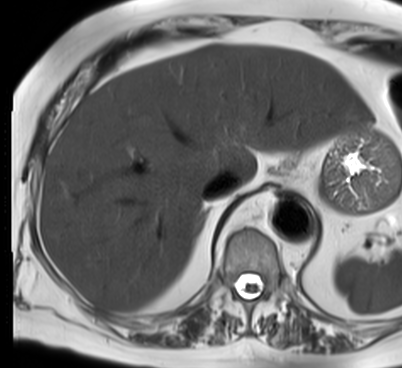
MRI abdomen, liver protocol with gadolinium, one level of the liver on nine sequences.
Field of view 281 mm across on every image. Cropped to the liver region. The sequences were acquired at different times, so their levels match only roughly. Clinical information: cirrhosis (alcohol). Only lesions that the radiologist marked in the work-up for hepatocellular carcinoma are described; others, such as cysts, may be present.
Image 1 of 9: Single-shot T2 without fat suppression.
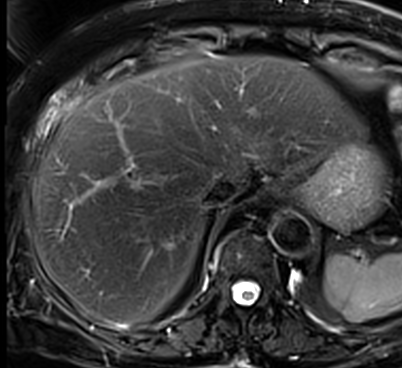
Image 2 of 9: T2 fat-sat. A 13 mm lesion in segment VIII is slightly brighter than the liver on T2.
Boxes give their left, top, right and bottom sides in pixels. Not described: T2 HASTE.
The lesion in segment VIII lies within left=151, top=170, right=161, bottom=182.
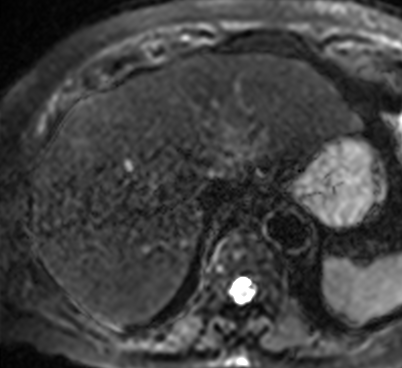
Image 3 of 9: DWI at low b-value, b50.
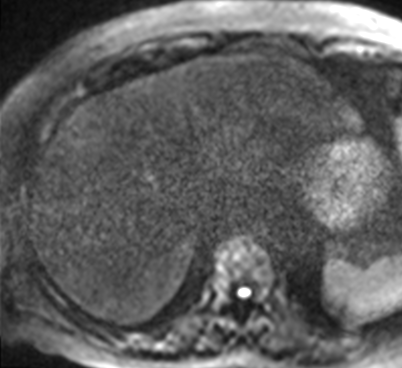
Image 4 of 9: DWI at high b-value, b800. The lesion in segment VIII is not visible on high b-value diffusion.
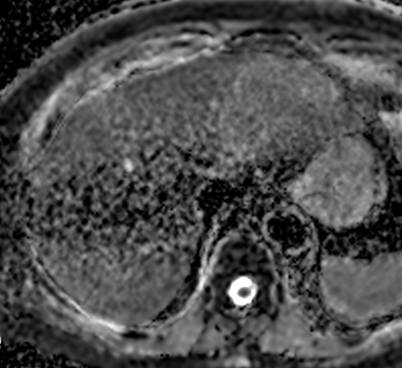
Image 5 of 9: ADC map. The lesion in segment VIII cannot be told from the liver on the ADC map.
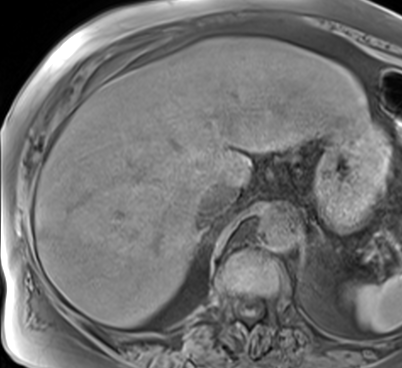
Image 6 of 9: Fat-suppressed T1 before contrast. The lesion in segment VIII is about isointense to the liver on pre-contrast T1. The lesion in segment VIII lies within left=152, top=178, right=159, bottom=186.
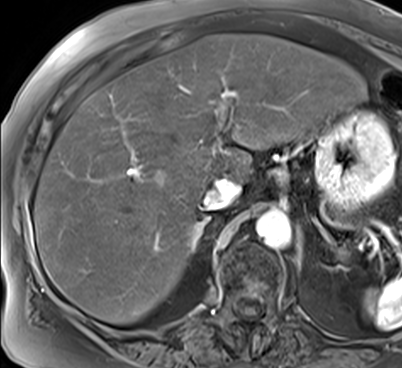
Image 7 of 9: Fat-suppressed T1, arterial phase. The lesion in segment VIII enhances more than the liver in the arterial phase. Bounding box of the lesion in segment VIII: left=155, top=171, right=164, bottom=186.
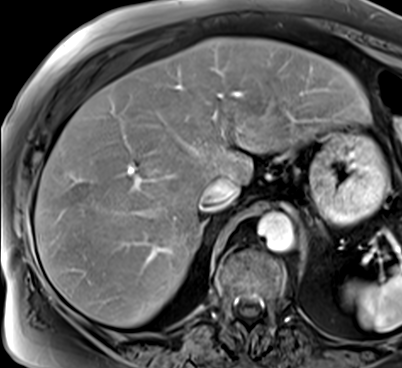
Image 8 of 9: T1 fat-sat after contrast, portal venous phase. The lesion in segment VIII has nearly the same signal as the liver in the portal venous phase and is bordered by an enhancing capsule. Bounding box of the lesion in segment VIII: left=150, top=170, right=159, bottom=180.
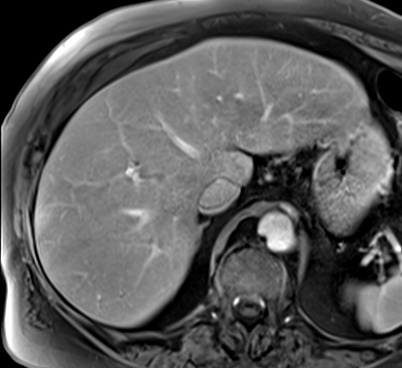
Image 9 of 9: Delayed phase T1 with fat suppression. The lesion in segment VIII shows washout in the delayed phase. Bounding box of the lesion in segment VIII: left=154, top=172, right=163, bottom=178.
{"findings": "No restricted diffusion is seen. These views pass off its widest part.", "impression": "13 mm lesion in segment VIII. Major LI-RADS features recorded: arterial phase hyperenhancement, washout and an enhancing capsule. Further features on the exam: fat in the lesion. LI-RADS category LR-5 (definitely HCC). Diagnosed as hepatocellular carcinoma on imaging. Another marked finding is a 12 mm segment VI lesion (LR-5, HCC by imaging)."}